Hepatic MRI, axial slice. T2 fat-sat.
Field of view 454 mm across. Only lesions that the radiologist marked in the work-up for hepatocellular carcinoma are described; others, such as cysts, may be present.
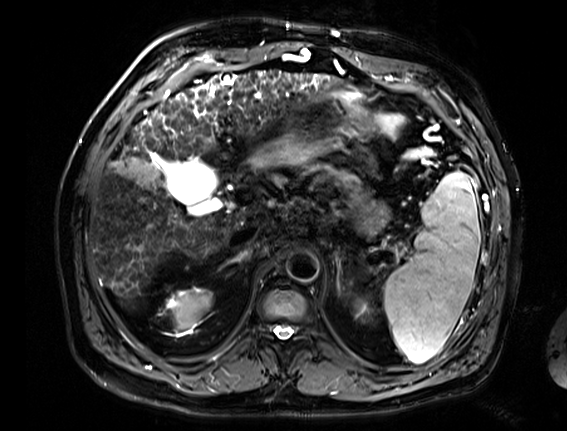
There is a 4.8 cm lesion in segment V. It is hyperintense on T2.
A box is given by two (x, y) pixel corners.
The lesion lies within (108, 157)-(160, 189).